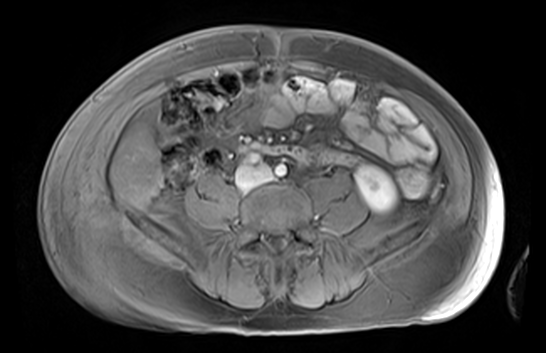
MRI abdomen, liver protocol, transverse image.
Arterial phase T1 with fat suppression.
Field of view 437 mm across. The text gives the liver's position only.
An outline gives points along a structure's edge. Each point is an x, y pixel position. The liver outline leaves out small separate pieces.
The liver's border passes through (140, 123) (152, 128) (154, 132) (155, 151) (157, 153) (157, 169) (159, 171) (159, 190) (152, 207) (142, 214) (136, 214) (119, 202) (114, 195) (109, 182) (109, 164) (121, 138) (134, 125).